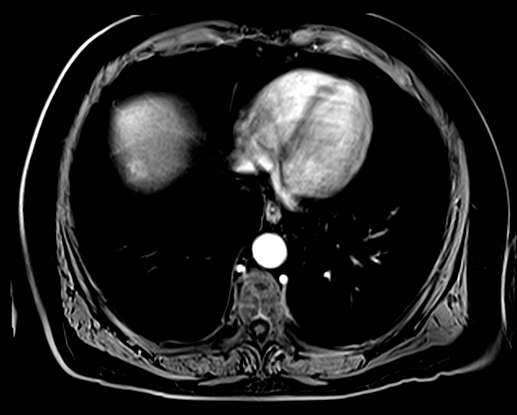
MRI of the liver, axial slice.
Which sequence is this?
Fat-suppressed T1, delayed phase.
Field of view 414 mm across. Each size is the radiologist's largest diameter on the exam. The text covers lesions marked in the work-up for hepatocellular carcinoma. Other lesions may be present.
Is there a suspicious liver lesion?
This image shows a nodule of 19 mm in segment VIII. It is brighter than the liver in the delayed phase and shows no capsule. Washout in the delayed phase was recorded for this lesion but is not obvious on this image.
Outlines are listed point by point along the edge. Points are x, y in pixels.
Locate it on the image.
Outline of the nodule: 129,162 139,162 142,164 147,174 137,179 128,179 126,175 126,165.
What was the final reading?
With all sequences, the radiologist's category is LR-4 (probably HCC). Recorded as a presumed dysplastic nodule; not diagnosed as HCC.